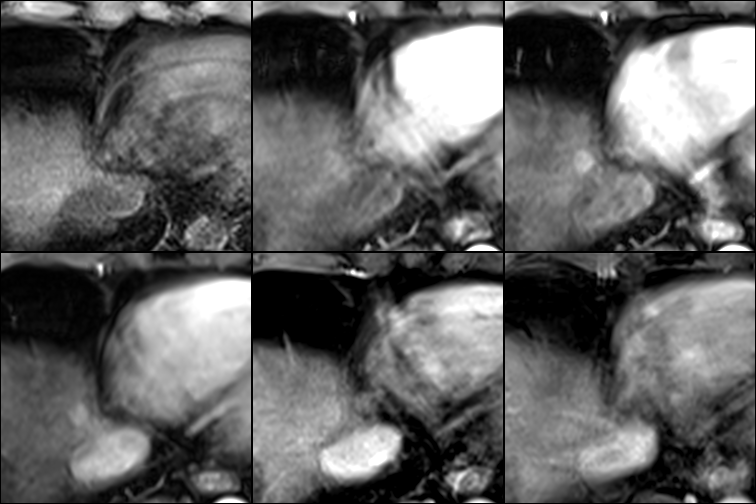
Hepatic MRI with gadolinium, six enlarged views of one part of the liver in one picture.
Tiles from left to right. Upper row: pre-contrast T1; first of three arterial acquisitions; arterial phase, second of three in one breath-hold. Lower row: third of three arterial acquisitions; portal venous phase; delayed phase.
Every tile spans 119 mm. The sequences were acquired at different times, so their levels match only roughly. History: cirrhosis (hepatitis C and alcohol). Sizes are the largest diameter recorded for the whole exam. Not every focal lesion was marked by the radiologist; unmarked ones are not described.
There is a 12 mm observation in segment IV. It enhances more than the liver in the arterial phase. It has no correlate on pre-contrast T1, in the portal venous phase or in the delayed phase.
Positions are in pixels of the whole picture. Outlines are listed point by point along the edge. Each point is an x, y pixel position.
On the third arterial phase tile, the outline of the observation runs through (76, 403) (82, 403) (88, 409) (87, 420) (81, 426) (76, 426) (70, 416) (70, 408). Major LI-RADS features recorded: arterial phase hyperenhancement. LI-RADS LR-4. The major features alone give LR-3; ancillary features allow a step up to LR-4. The radiologist's working diagnosis was a dysplastic nodule.